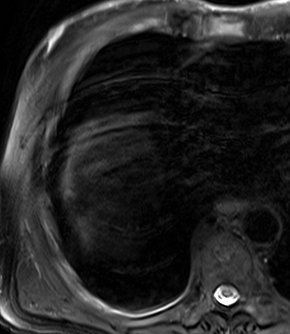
Liver MRI with an extracellular gadolinium agent, one level of the liver on six sequences.
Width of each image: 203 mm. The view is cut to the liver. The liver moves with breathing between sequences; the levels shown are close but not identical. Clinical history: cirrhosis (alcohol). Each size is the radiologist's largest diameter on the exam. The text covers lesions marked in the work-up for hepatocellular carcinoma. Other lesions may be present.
Image 1: T2 with fat suppression.
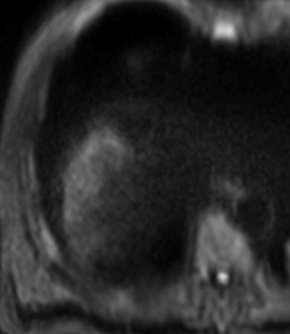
Image 2: DWI at high b-value (b = 600).
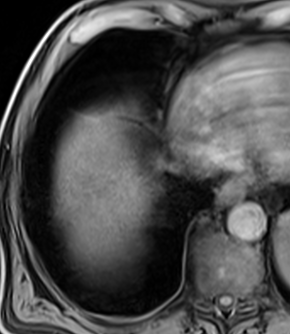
Image 3: Pre-contrast T1 with fat suppression. The 9 mm segment 8 lesion is not visible on pre-contrast T1.
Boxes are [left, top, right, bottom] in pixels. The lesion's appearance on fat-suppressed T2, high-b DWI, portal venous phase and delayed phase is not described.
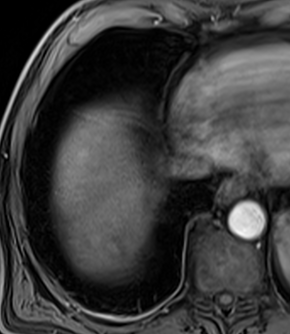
Image 4: T1 fat-sat after contrast, arterial phase. The lesion shows arterial phase hyperenhancement. Position of the lesion: [79, 149, 88, 156].
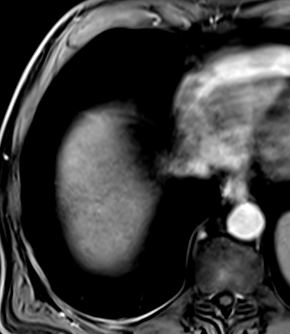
Image 5: Portal venous phase T1 with fat suppression.
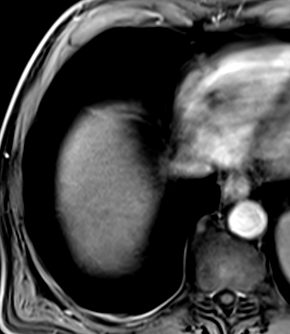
Image 6: Delayed phase T1 with fat suppression.
Impression: Lesion of 9 mm in segment 8. Major features: arterial phase hyperenhancement and washout. LR-4, probably HCC. Recorded as a presumed dysplastic nodule; not diagnosed as HCC.